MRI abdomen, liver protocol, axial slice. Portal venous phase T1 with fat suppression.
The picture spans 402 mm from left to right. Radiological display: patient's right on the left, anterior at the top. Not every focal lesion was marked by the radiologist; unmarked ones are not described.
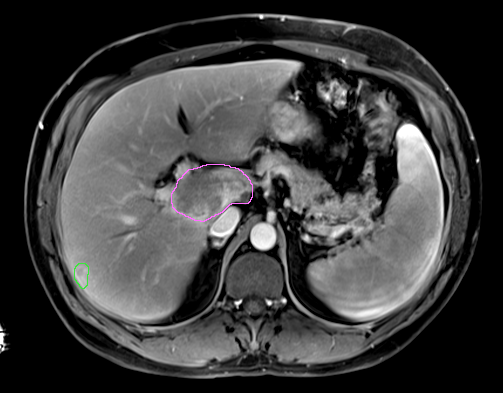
- Findings: Lesion of 19 mm in segment 7. It has nearly the same signal as the liver in the portal venous phase and is bordered by an enhancing capsule. The radiologist also recorded washout in the portal venous phase, which is at most subtle on this image. There is a 70 mm segment 1 lesion. It shows subtle washout in the portal venous phase and is bordered by an enhancing capsule.
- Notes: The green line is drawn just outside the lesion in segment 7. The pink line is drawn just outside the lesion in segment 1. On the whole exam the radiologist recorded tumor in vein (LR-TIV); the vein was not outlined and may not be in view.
- Impression: Whole exam. The lesion in segment 7: LR-5, biopsy-proven HCC. The lesion in segment 1: recorded as HCC.